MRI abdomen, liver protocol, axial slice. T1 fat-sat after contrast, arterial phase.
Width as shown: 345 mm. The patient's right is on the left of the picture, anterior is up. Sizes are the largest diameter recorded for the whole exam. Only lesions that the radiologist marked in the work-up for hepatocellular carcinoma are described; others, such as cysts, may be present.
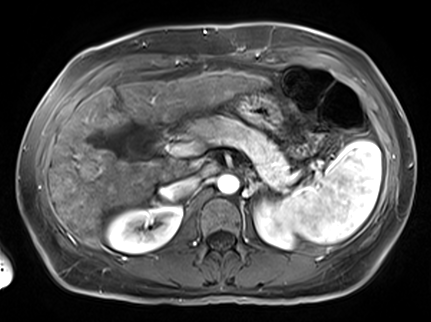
- Findings: 1.6 cm segment 5 observation. It is hyperintense in the arterial phase.
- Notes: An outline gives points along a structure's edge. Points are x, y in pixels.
- Position: Outline of the observation: 86,163 93,163 98,168 96,175 89,181 84,179 80,173 82,167.